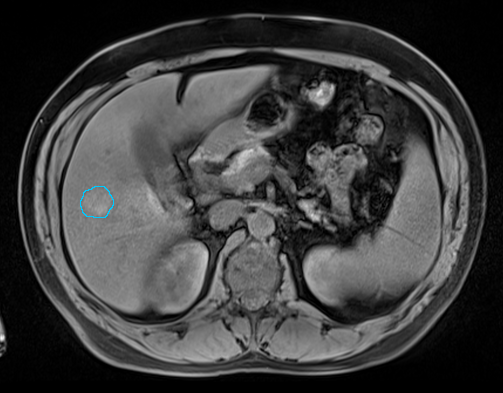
MRI abdomen, liver protocol, axial image.
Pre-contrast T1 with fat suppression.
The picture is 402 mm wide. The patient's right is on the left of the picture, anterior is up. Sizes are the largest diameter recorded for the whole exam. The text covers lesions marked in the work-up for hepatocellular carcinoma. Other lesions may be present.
FINDINGS: A 24 mm lesion in segment 5 is seen. It is mildly hyperintense on pre-contrast T1.
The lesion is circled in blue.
Conclusion: With all sequences, the radiologist's category is LR-3 (intermediate probability of malignancy). Recorded as a presumed dysplastic nodule; not diagnosed as HCC.